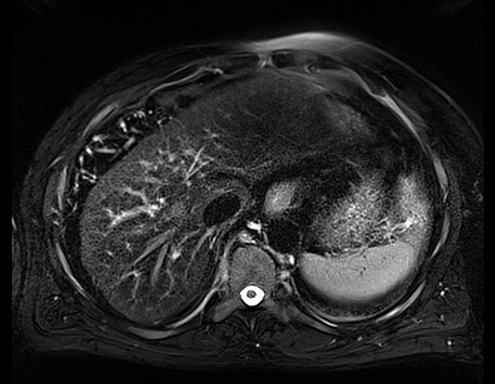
Hepatic MRI, axial slice.
T2 fat-sat.
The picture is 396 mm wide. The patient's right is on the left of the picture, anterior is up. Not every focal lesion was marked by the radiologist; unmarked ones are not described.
Findings: There is an observation of 21 mm in segment VI. It is mildly hyperintense on T2. This slice passes off its center.
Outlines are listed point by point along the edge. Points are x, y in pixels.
Outline of the observation: 175,204 180,204 182,207 178,216 172,214 172,207.
Conclusion: With all sequences, the radiologist's category is LR-5 (definitely HCC). Biopsy: well differentiated hepatocellular carcinoma.